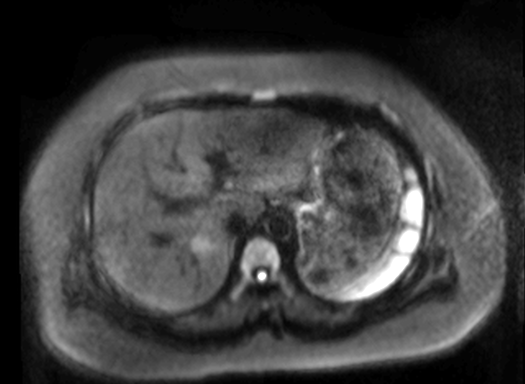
Hepatic MRI, transverse image.
DWI at high b-value, b800.
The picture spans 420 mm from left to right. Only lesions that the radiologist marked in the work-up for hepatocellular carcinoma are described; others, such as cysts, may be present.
Findings: An observation of 21 mm in segment 7 is seen. It has high signal on high b-value diffusion.
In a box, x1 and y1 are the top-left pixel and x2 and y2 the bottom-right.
Bounding box of the observation: x1=190 y1=236 x2=209 y2=250.
Summary: With all sequences, the radiologist's category is LI-RADS LR-5. Tissue diagnosis: well differentiated HCC.